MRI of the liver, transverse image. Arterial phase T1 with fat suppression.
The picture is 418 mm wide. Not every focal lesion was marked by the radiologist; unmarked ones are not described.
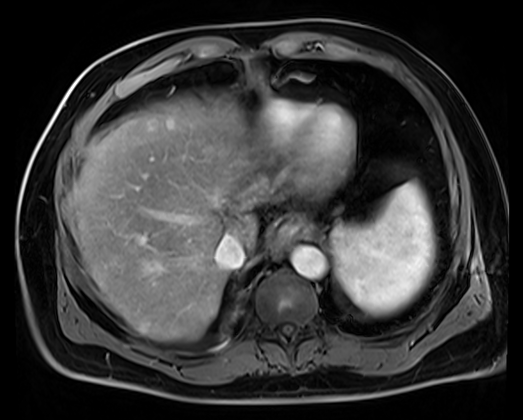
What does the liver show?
Observation in segment II. It enhances more than the liver in the arterial phase. It is cut away from its widest part here.
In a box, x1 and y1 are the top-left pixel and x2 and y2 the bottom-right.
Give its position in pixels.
Position of the observation: x1=167 y1=118 x2=173 y2=129.